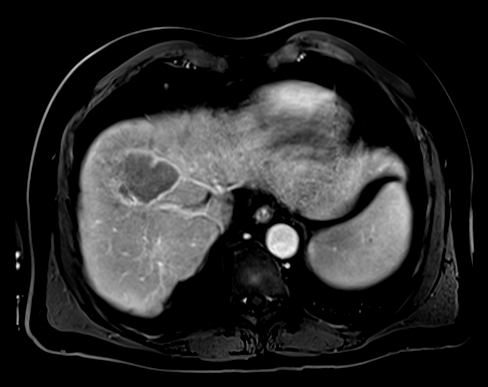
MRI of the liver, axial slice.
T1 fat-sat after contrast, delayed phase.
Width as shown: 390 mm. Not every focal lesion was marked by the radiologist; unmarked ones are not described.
Description: 70 mm observation in segment 8. It washes out in the delayed phase and has an enhancing capsule.
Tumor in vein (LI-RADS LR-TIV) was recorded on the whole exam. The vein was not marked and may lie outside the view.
IMPRESSION: Recorded as hepatocellular carcinoma.